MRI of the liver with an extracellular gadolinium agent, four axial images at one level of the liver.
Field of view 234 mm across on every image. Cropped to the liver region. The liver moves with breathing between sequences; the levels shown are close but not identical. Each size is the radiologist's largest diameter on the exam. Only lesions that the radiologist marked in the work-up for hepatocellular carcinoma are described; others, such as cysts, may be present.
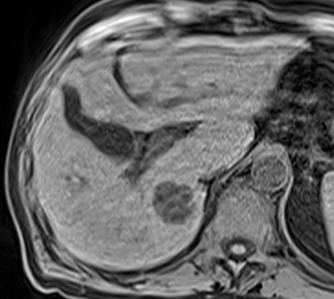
Image 1 of 4: Pre-contrast T1 with fat suppression. A lesion of 35 mm in segment 7 is hypointense on pre-contrast T1.
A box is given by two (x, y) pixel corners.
Bounding box of the lesion: (147, 182)-(195, 226).
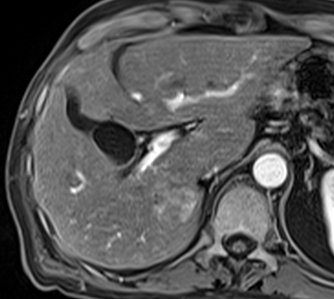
Image 2 of 4: T1 fat-sat after contrast, arterial phase. The lesion is hyperenhancing in the arterial phase. Position of the lesion: (152, 184)-(199, 223).
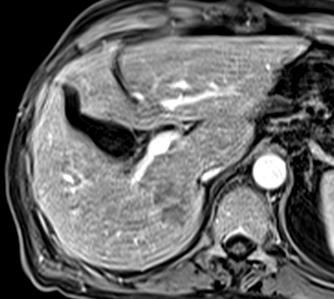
Image 3 of 4: Fat-suppressed T1, portal venous phase. The lesion shows washout in the portal venous phase and has an enhancing capsule. The lesion lies within (147, 180)-(195, 225).
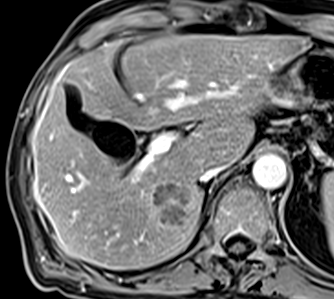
Image 4 of 4: T1 fat-sat after contrast, delayed phase. The lesion washes out in the delayed phase and has an enhancing capsule. Bounding box of the lesion: (147, 180)-(195, 225).
IMPRESSION: Lesion of 35 mm in segment 7. Also recorded: fat in the lesion. LR-5 (definitely HCC). Biopsy: well differentiated hepatocellular carcinoma.